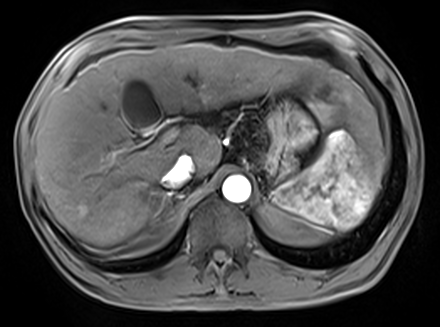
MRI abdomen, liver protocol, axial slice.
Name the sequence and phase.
Fat-suppressed T1, arterial phase.
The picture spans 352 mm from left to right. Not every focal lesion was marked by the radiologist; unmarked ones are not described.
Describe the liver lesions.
This image shows a 15 mm segment 7 lesion. It is hyperenhancing in the arterial phase. It is cut away from its widest part here.
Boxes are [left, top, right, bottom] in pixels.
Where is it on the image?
Bounding box of the lesion: [79, 205, 88, 215].
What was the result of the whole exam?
On the whole exam it was read as LI-RADS category LR-5 (definitely HCC). Diagnosed as hepatocellular carcinoma on imaging.